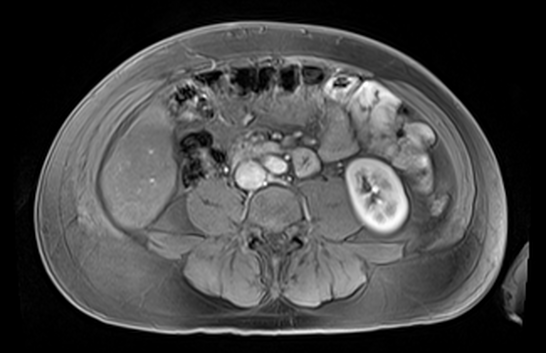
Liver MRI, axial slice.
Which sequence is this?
T1 fat-sat after contrast, arterial phase.
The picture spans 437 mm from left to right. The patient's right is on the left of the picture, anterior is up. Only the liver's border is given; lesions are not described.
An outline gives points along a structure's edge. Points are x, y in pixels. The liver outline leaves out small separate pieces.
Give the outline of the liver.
Liver outline: 156,96 160,96 160,116 164,125 167,145 170,151 170,161 172,163 170,192 167,197 167,202 159,217 153,219 148,226 142,228 129,228 116,216 106,202 101,190 101,185 97,180 99,174 99,157 108,139 136,110 136,108 145,99 153,99.